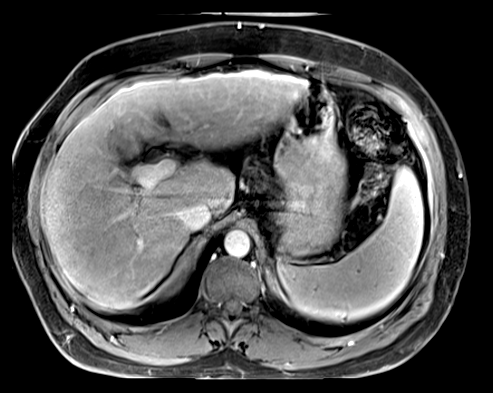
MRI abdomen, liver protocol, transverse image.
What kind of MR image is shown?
Fat-suppressed T1, portal venous phase.
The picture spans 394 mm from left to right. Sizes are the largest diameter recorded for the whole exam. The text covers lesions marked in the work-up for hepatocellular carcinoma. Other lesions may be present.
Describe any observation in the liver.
There is a nodule in segment VIII. It has nearly the same signal as the liver in the portal venous phase. The radiologist also recorded an enhancing capsule in the portal venous phase. Washout in the portal venous phase was recorded for this lesion and is subtle at most on this image.
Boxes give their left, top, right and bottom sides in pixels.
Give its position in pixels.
The nodule lies within left=86, top=167, right=109, bottom=193.
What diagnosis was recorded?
With all sequences, the radiologist's category is LR-5, definitely HCC. Diagnosed as hepatocellular carcinoma on imaging.